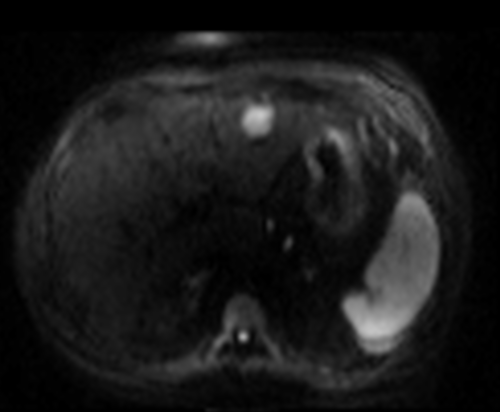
MRI of the liver, axial slice.
Diffusion-weighted, high b-value (b = 800).
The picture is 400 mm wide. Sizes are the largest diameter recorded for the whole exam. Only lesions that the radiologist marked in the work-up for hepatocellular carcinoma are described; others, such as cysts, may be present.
- Findings: There is an observation of 42 mm in segment III. It is markedly hyperintense on high b-value diffusion. It is cut away from its widest part here.